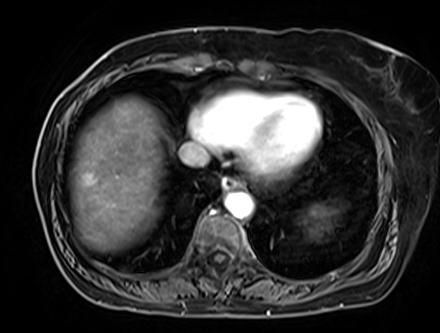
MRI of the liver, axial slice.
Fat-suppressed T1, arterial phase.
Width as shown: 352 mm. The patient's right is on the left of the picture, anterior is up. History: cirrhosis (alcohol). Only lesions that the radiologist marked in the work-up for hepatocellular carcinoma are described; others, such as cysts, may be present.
Reading: A 14 mm observation in segment VII is seen. It shows arterial phase hyperenhancement.
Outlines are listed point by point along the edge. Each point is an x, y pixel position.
Outline of the observation: 89,173 92,173 96,180 94,184 87,185 85,184 83,175 87,175.